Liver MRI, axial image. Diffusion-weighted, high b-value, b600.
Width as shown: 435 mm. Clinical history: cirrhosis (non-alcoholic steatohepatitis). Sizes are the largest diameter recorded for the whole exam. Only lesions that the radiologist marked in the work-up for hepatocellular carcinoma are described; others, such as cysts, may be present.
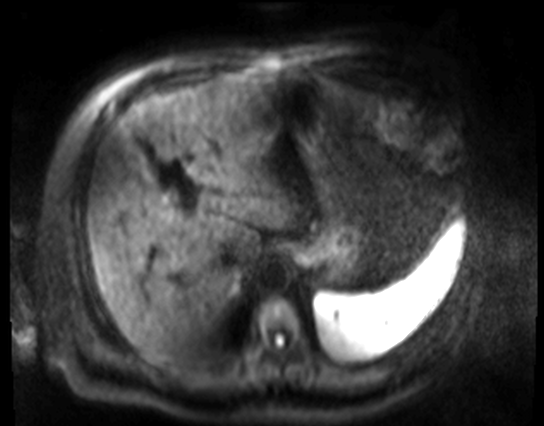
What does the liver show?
No HCC was found on this exam.